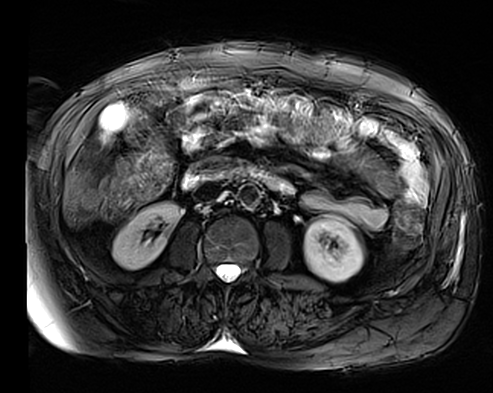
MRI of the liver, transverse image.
T2 fat-sat.
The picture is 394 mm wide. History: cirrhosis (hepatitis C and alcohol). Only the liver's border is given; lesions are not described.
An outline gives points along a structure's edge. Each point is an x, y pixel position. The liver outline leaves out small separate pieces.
Liver outline: (76, 175) (84, 179) (97, 194) (93, 211) (80, 224) (73, 224) (68, 220) (65, 214) (65, 198) (67, 195) (68, 184) (71, 178).